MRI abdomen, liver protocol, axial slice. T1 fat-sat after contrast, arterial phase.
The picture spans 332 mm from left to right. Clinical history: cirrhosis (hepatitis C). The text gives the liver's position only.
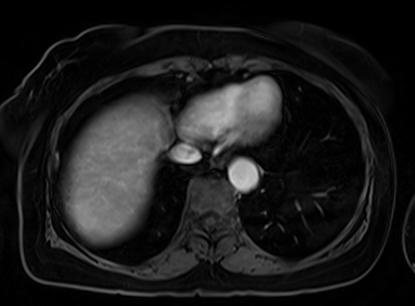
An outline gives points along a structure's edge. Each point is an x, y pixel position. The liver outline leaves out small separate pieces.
Liver outline: 133,96 150,96 162,101 171,113 175,136 173,143 162,150 153,161 146,208 136,227 124,239 111,243 99,243 78,233 70,224 63,201 64,175 74,146 83,131 105,109 121,99.